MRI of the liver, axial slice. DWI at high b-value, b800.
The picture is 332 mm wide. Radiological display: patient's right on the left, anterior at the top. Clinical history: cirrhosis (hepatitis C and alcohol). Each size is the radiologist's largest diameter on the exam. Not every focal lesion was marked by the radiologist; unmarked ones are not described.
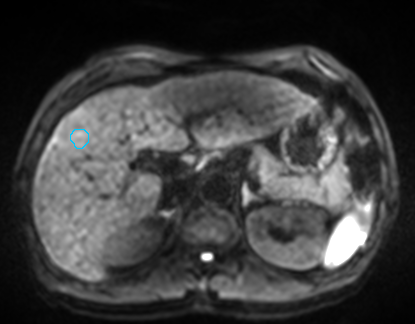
This image shows a 2.2 cm segment V observation. It is slightly brighter than the liver on high b-value diffusion. This slice passes off its center.
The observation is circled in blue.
Reading of the full exam: LR-5, definitely HCC. Tissue diagnosis: poorly differentiated HCC.